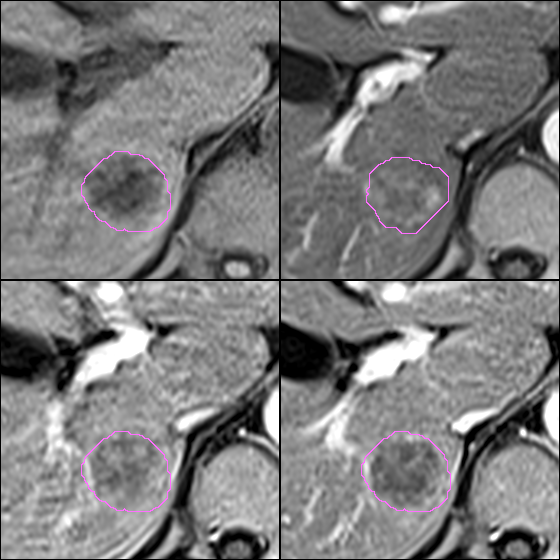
Hepatic MRI with gadolinium, four enlarged views of one part of the liver in one picture.
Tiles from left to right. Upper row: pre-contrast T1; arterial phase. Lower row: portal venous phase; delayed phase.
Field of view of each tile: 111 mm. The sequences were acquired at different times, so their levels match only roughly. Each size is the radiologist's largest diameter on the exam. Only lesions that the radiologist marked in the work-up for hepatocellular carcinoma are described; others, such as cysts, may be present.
Description: This image shows an observation of 35 mm in segment 7. It is hypointense on pre-contrast T1. It shows arterial phase hyperenhancement. It is darker than the liver in the portal venous phase (washout). It washes out in the delayed phase and has an enhancing capsule.
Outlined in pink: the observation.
Impression: Observation of 35 mm in segment 7. Also recorded: fat in the lesion. LR-5, definitely HCC. Tissue diagnosis: well differentiated HCC.